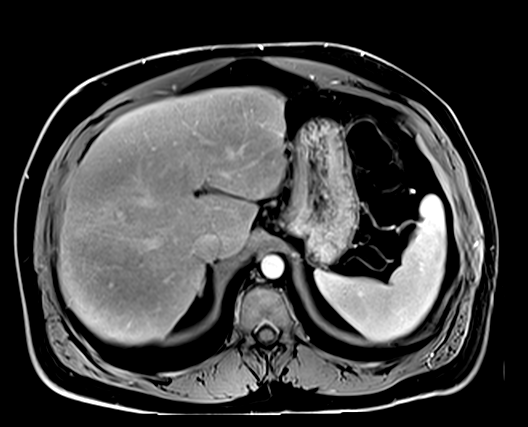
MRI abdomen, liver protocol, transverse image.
Delayed phase T1 with fat suppression.
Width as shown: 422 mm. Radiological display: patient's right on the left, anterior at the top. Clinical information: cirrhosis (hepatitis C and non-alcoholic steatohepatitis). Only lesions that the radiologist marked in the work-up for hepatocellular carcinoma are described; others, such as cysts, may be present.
This patient had no HCC.